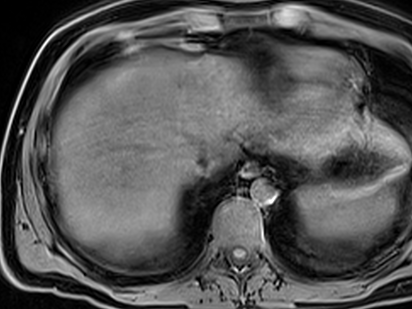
Liver MRI with extracellular contrast, six matched axial images.
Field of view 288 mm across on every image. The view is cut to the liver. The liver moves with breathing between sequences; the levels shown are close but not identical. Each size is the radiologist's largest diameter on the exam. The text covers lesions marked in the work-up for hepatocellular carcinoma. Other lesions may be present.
1. Unenhanced T1 fat-sat.
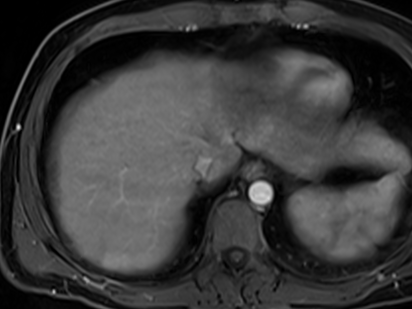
2. Early post-contrast T1 with fat suppression.
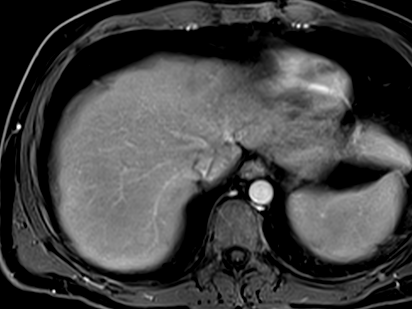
3. Fat-suppressed T1, portal venous phase.
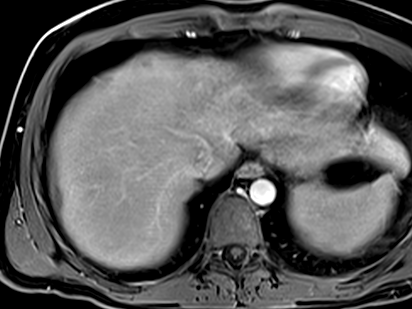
4. Fat-suppressed T1, delayed phase.
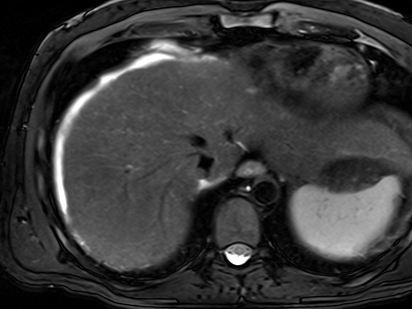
5. T2 fat-sat.
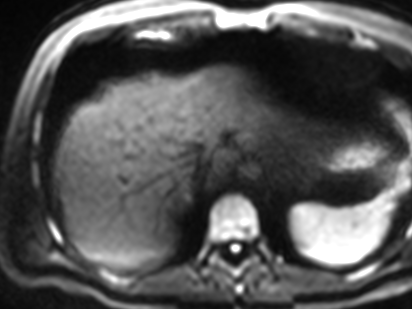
6. DWI at high b-value, b800.
IMPRESSION: No HCC was found on this exam. Background: cirrhosis.